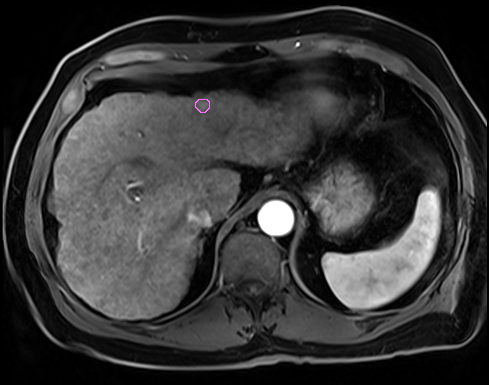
MRI of the liver, axial image.
Arterial phase T1 with fat suppression.
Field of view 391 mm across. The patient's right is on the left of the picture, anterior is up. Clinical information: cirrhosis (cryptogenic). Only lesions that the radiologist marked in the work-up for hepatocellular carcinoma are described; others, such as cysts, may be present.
Reading: There is a 10 mm observation in segment 2. It is hyperenhancing in the arterial phase.
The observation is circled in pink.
Conclusion: Reading of the full exam: LI-RADS category LR-3 (intermediate probability of malignancy). The radiologist's working diagnosis was a dysplastic nodule.